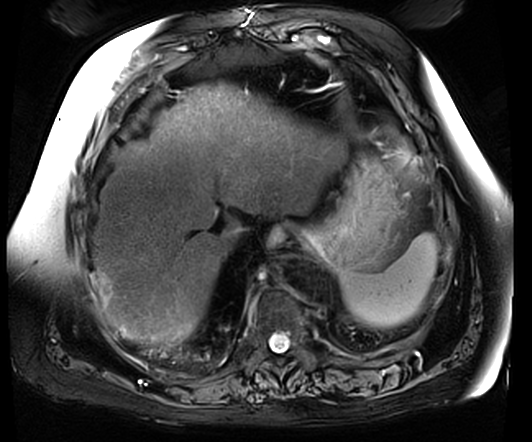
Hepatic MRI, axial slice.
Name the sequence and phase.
Fat-suppressed T2.
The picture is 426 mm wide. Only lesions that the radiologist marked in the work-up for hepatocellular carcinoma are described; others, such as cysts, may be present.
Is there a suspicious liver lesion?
No HCC was found on this exam. Background: cirrhosis.